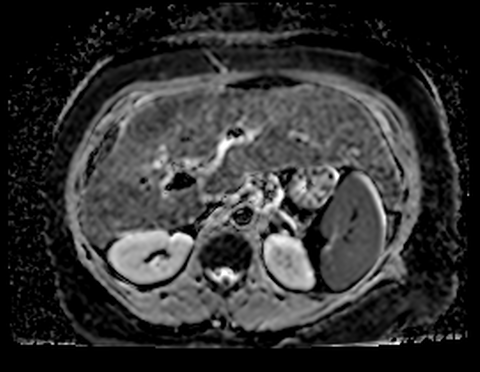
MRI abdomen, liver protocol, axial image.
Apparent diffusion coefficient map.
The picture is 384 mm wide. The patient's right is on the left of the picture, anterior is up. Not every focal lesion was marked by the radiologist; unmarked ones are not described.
Impression: This patient had no HCC. Background: cirrhosis.